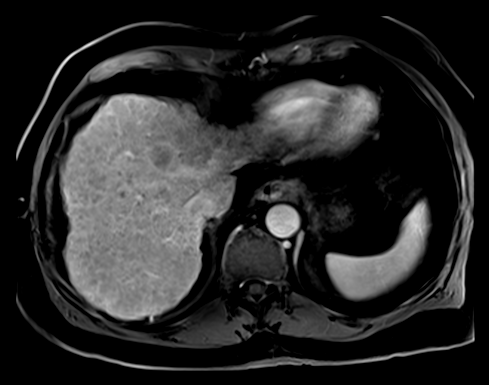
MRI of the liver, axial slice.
T1 fat-sat after contrast, delayed phase.
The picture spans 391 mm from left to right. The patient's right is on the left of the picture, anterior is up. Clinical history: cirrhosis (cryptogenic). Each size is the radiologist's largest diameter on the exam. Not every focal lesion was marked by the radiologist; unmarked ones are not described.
- Findings: A 31 mm segment 4 mass is seen. It shows washout in the delayed phase. An enhancing capsule in the delayed phase was recorded for this lesion.
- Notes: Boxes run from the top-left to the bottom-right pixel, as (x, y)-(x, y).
- Position: Position of the mass: (151, 146)-(177, 171).
- Impression: Reading of the full exam: LI-RADS category LR-5 (definitely HCC). HCC by imaging criteria.